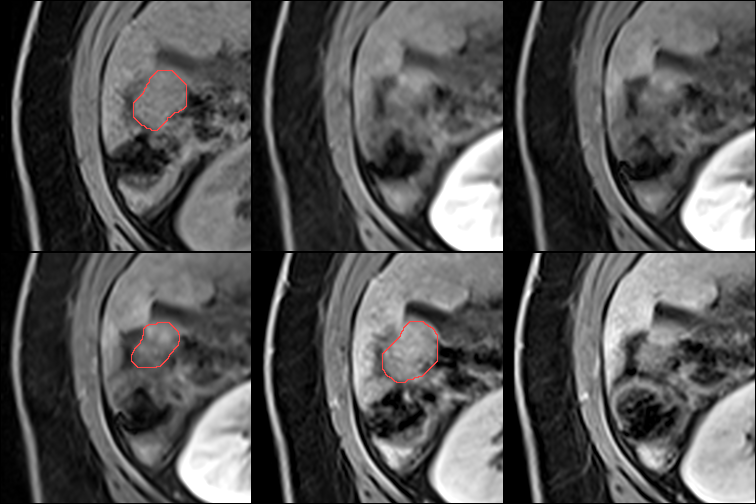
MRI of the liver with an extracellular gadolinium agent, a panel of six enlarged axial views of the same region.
Top row, left to right: pre-contrast T1; arterial phase, first of three in one breath-hold; second of three arterial acquisitions. Bottom row: arterial phase, third of three in one breath-hold; portal venous phase; delayed phase.
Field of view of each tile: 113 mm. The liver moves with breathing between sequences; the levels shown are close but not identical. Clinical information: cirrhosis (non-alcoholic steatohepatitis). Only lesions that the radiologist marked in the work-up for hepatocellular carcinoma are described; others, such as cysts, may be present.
Description: There is a 3.0 cm segment 5 observation. It has nearly the same signal as the liver on pre-contrast T1. It is darker than the liver in the arterial phase. It has nearly the same signal as the liver in the portal venous phase. The radiologist also recorded arterial phase hyperenhancement, which is hard to see on these views.
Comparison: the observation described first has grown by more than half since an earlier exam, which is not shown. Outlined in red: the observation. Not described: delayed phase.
Conclusion: 3.0 cm segment 5 observation. Major features: arterial phase hyperenhancement, an enhancing capsule and threshold growth. LR-5, definitely HCC. Biopsy: well differentiated hepatocellular carcinoma.